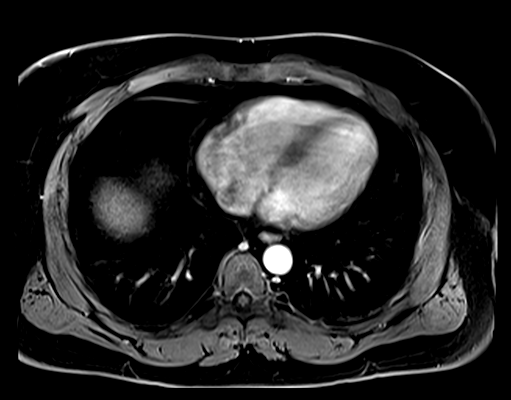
Liver MRI, axial slice.
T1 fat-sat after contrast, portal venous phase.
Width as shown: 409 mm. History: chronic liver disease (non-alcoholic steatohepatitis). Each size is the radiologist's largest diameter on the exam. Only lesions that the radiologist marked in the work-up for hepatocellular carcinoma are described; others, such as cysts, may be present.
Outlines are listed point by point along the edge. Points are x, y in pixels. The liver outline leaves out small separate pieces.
Liver outline: 155,167 161,168 168,177 170,186 168,189 160,192 153,199 150,207 150,215 145,228 141,233 135,236 121,234 110,228 101,218 96,209 96,198 101,190 110,182 140,182.